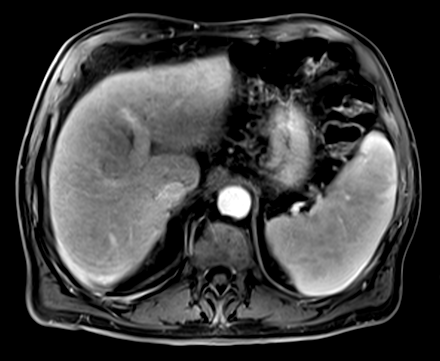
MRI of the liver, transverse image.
Fat-suppressed T1, portal venous phase.
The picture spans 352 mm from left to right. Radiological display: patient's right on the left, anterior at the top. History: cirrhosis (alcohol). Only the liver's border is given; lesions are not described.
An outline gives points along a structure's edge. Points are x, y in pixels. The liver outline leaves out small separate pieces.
The outline of the liver runs through 216,59 230,59 236,69 235,82 227,98 226,106 224,108 223,124 217,139 206,144 187,145 184,148 184,151 189,156 193,164 192,174 189,174 178,165 170,165 168,167 159,182 163,194 169,198 168,203 144,237 132,260 127,263 108,264 105,261 90,255 69,237 63,228 57,209 56,179 59,167 60,149 71,118 83,102 97,88 114,78 131,72 178,68 180,66 194,65 196,63.